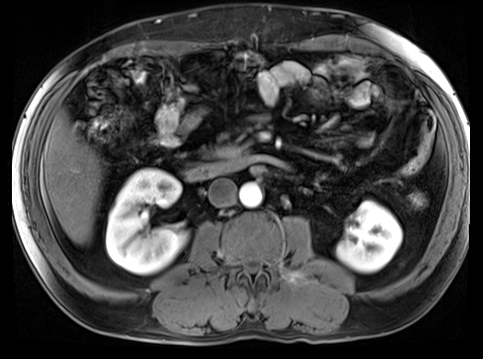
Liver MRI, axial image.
T1 fat-sat after contrast, arterial phase.
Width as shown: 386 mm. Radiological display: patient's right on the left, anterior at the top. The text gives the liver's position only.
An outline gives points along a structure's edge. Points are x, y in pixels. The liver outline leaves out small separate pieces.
Liver outline: 65,113 68,123 79,142 91,154 98,166 98,179 94,199 92,227 90,235 85,242 76,239 68,232 65,224 53,205 49,188 48,160 50,141 62,114.